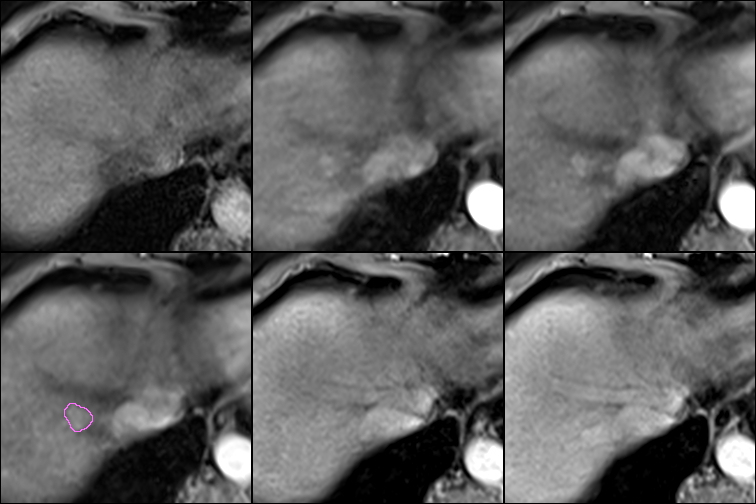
MRI abdomen, liver protocol with gadolinium, six enlarged views of one part of the liver in one picture.
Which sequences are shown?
Top row, left to right: pre-contrast T1; first of three arterial acquisitions; arterial phase, second of three in one breath-hold. Bottom row: arterial phase, third of three in one breath-hold; portal venous phase; delayed phase.
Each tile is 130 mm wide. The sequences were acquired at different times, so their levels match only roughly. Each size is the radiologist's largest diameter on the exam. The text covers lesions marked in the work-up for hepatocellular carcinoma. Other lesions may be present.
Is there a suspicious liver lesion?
An observation of 13 mm in segment VIII is seen. It shows arterial phase hyperenhancement. It is not visible on pre-contrast T1, in the portal venous phase or in the delayed phase. Seen only after contrast and without washout or capsule, it fits nodule-like arterial phase hyperenhancement (NAPH).
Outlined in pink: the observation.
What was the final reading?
13 mm observation in segment VIII. LI-RADS category LR-3 (intermediate probability of malignancy). Recorded as a presumed dysplastic nodule; not diagnosed as HCC.